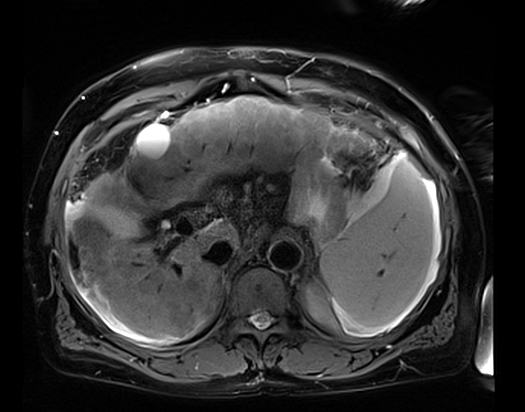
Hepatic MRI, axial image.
T2 fat-sat.
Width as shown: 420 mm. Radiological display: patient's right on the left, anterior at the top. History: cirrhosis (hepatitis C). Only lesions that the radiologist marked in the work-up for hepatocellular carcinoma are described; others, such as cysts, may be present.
Summary: No hepatocellular carcinoma was diagnosed in this patient.